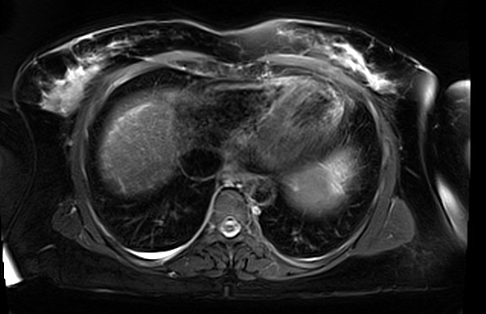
Liver MRI, T2 with fat suppression, seven axial slices through the liver from superior to inferior.
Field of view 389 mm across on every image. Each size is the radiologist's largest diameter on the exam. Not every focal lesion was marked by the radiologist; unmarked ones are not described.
Image 1
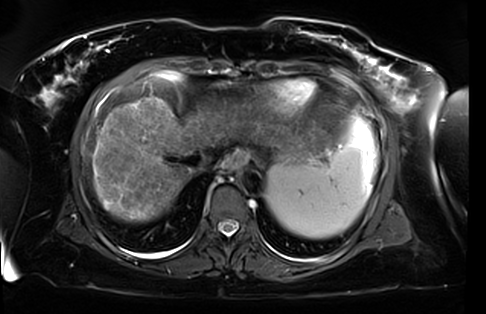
Image 2
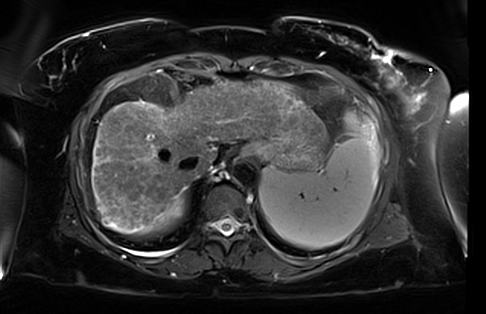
Image 3
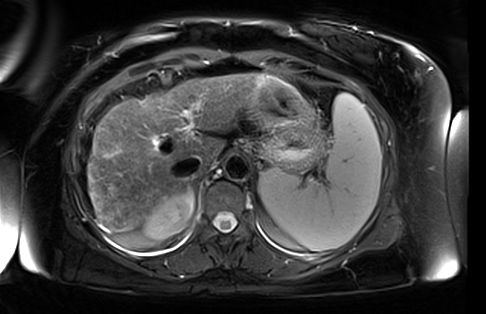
Image 4
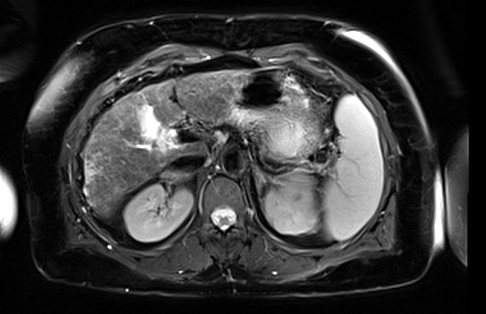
Image 5: A nodule of 13 mm in segment 5 is slightly brighter than the liver on T2.
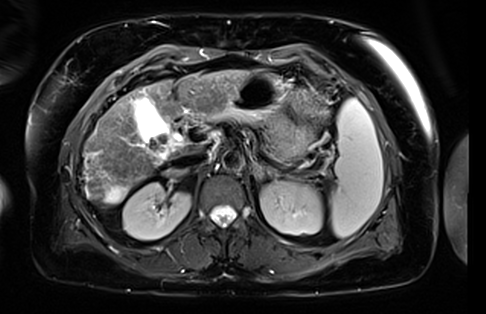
Image 6: The nodule in segment 5 is seen again.
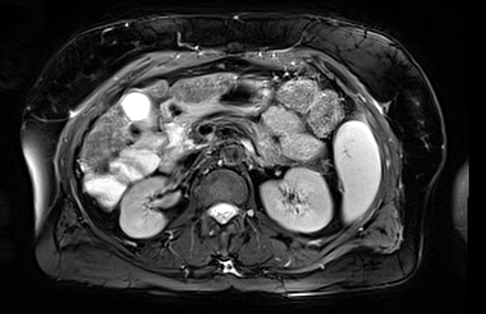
Image 7
The nodule of 11 mm in segment 8 cannot be told from the liver on T2. Marked on the whole exam (two): nodule of 11 mm in segment 8, LR-3, presumed dysplastic nodule; 13 mm nodule in segment 5, LR-4, biopsy-proven HCC. Single tumor, very early stage by the Barcelona criteria. Background: cirrhosis. Background liver as recorded for the exam: extensive cirrhotic distortion and a nodular contour.